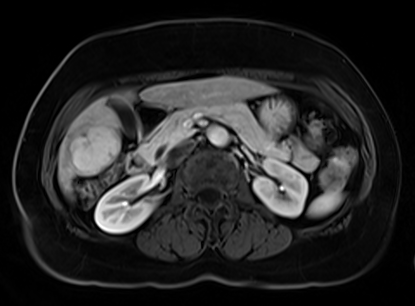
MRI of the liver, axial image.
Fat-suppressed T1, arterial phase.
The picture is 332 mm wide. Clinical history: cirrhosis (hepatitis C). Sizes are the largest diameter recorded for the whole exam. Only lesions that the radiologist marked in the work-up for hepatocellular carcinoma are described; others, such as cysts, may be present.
Findings: 47 mm segment 5 lesion. It enhances more than the liver in the arterial phase.